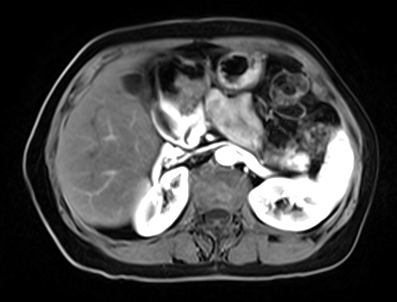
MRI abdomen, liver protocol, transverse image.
Fat-suppressed T1, arterial phase.
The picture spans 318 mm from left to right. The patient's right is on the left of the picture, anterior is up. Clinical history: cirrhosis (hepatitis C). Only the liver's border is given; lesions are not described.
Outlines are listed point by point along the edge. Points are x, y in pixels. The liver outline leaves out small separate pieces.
The outline of the liver runs through 144,53 154,53 137,65 133,70 120,73 118,75 118,81 121,90 133,98 144,109 151,130 156,139 155,152 147,168 140,177 130,213 123,220 117,222 95,221 83,215 78,210 65,190 57,164 60,146 67,127 72,119 73,113 93,88 93,84 101,74 108,67 123,58.